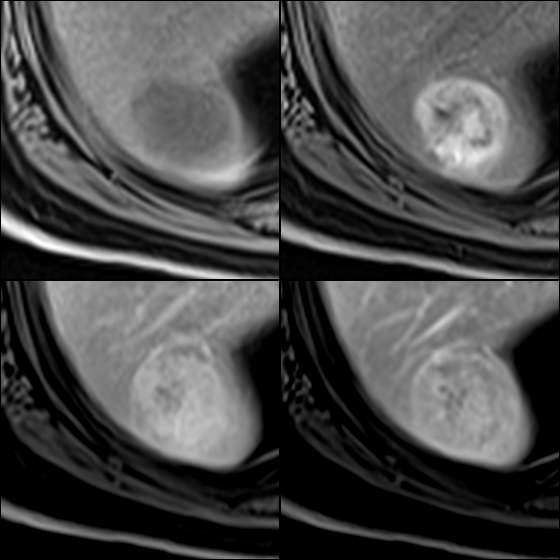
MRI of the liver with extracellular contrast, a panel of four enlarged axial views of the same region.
Tiles from left to right. Upper row: pre-contrast T1; arterial phase. Lower row: portal venous phase; delayed phase.
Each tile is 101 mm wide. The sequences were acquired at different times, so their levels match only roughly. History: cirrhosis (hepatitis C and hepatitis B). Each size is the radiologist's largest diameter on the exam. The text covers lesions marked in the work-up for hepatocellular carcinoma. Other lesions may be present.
- Findings: A lesion of 50 mm in segments 6 and 7 is seen. It has low signal on pre-contrast T1. It enhances more than the liver in the arterial phase. It remains hyperintense to the liver in the portal venous phase without washout. It stays brighter than the liver in the delayed phase (no washout). The radiologist also recorded an enhancing capsule.
- Impression: 50 mm lesion in segments 6 and 7. Further features on the exam: necrosis. LR-5 (definitely HCC). Diagnosed as hepatocellular carcinoma on imaging.